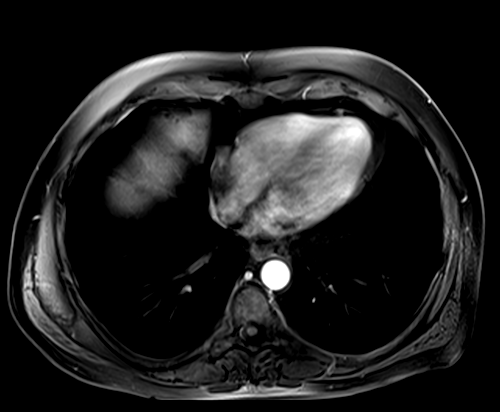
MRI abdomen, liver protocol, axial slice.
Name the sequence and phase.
T1 fat-sat after contrast, portal venous phase.
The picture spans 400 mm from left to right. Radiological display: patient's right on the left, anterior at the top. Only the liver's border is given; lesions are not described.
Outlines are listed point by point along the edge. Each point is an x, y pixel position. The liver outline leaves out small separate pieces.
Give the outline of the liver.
The outline of the liver runs through 164,122 199,122 203,124 206,129 206,143 200,157 197,158 192,168 189,169 184,179 157,206 137,217 128,218 122,221 111,220 106,215 101,204 101,190 107,177 123,157 126,149 138,135.